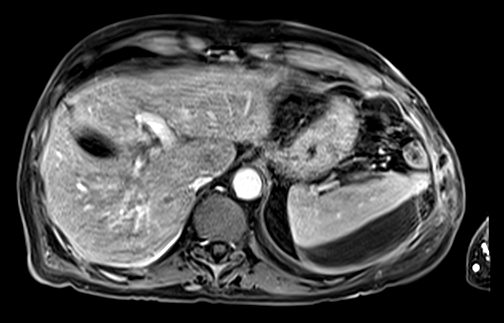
MRI abdomen, liver protocol, transverse image.
T1 fat-sat after contrast, portal venous phase.
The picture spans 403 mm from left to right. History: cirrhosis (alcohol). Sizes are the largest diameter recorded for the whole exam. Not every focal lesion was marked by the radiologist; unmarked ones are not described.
This image shows a lesion of 3.5 cm in segment VII. It shows subtle washout in the portal venous phase. This slice passes off its center. An enhancing capsule in the portal venous phase was recorded for this lesion.
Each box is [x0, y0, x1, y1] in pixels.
Position of the lesion: [158, 202, 181, 229]. With all sequences, the radiologist's category is LR-5, definitely HCC. Tissue diagnosis: well differentiated HCC.